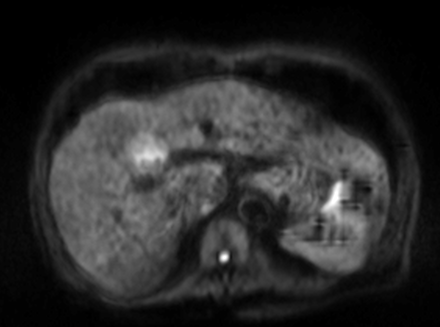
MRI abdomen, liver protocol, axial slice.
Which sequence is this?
Diffusion-weighted, high b-value (b = 600 s/mm²).
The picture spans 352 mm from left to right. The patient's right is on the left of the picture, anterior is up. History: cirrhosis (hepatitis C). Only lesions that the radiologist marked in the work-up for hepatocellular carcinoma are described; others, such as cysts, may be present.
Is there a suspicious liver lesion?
There is a 15 mm lesion in segment 7. It is slightly brighter than the liver on high b-value diffusion. It is cut away from its widest part here. A 17 mm segment 1 lesion is seen. It has high signal on high b-value diffusion. This slice passes off its center.
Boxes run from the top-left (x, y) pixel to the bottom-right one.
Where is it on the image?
The lesion in segment 7 lies within (98, 254) to (106, 261). The lesion in segment 1 lies within (202, 203) to (212, 214).
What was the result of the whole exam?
Whole exam. The lesion in segment 7: LR-5, HCC by imaging. The lesion in segment 1: LR-5, HCC by imaging.